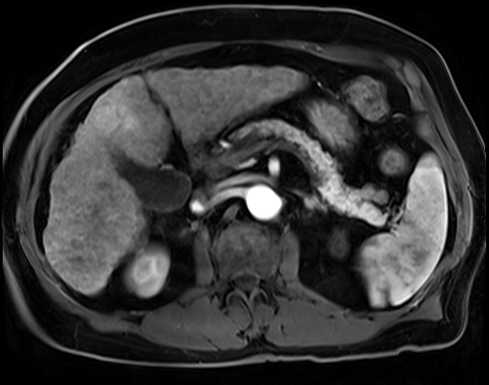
MRI abdomen, liver protocol, axial image.
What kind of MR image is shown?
Fat-suppressed T1, arterial phase.
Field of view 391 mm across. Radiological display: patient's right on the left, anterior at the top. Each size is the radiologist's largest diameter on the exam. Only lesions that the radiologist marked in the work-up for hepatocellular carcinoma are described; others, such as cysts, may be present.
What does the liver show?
There is a 4.5 cm segment 4 observation. It enhances more than the liver in the arterial phase.